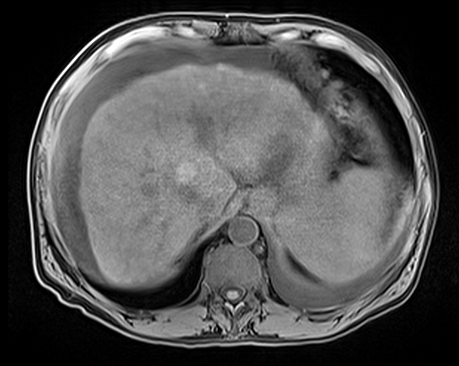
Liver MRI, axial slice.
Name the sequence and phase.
Unenhanced T1 fat-sat.
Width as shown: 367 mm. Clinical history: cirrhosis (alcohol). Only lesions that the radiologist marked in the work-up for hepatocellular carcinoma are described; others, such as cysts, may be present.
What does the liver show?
24 mm observation in segment 8. It has high signal on pre-contrast T1. It is cut away from its widest part here. A 28 mm segment 8 observation is seen. It is darker than the liver on pre-contrast T1. It is cut away from its widest part here.
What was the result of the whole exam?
Whole exam. The 24 mm observation in segment 8: LR-5, biopsy-proven HCC. The 28 mm observation in segment 8: LR-5, biopsy-proven HCC.